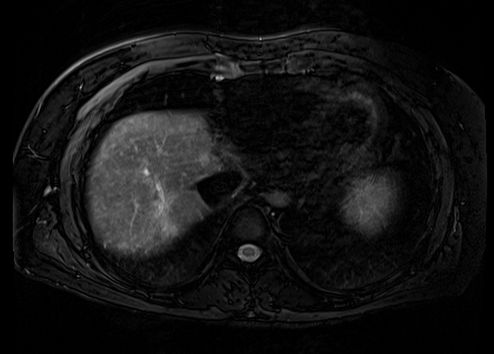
MRI of the liver, axial slice.
Fat-suppressed T2.
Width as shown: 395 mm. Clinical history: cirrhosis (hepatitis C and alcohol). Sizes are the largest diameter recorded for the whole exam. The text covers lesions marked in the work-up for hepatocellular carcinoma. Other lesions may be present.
This image shows a 1.2 cm nodule in segment IV. It is brighter than the liver on T2.
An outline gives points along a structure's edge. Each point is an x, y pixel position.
The outline of the nodule runs through (203, 154) (205, 154) (209, 159) (209, 162) (206, 166) (202, 165) (200, 160) (200, 157). With all sequences, the radiologist's category is LI-RADS LR-4. Recorded as a presumed dysplastic nodule; not diagnosed as HCC.